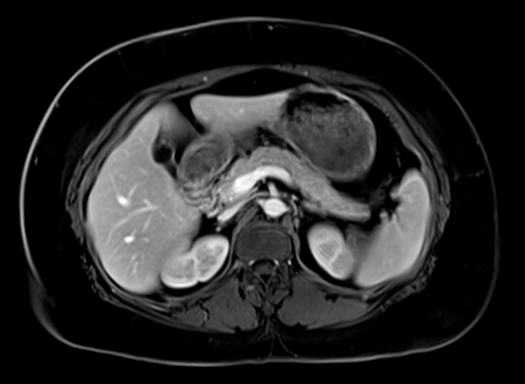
MRI of the liver, axial slice.
T1 fat-sat after contrast, portal venous phase.
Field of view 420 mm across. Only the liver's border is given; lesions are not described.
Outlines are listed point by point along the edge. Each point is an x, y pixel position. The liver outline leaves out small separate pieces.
The liver's border passes through (165, 104) (171, 105) (171, 112) (173, 114) (173, 120) (171, 122) (173, 135) (166, 147) (166, 161) (170, 165) (173, 183) (181, 192) (194, 202) (201, 202) (202, 211) (196, 223) (171, 243) (161, 265) (160, 284) (158, 288) (127, 288) (112, 275) (112, 272) (90, 230) (90, 178) (93, 175) (95, 168) (100, 163) (100, 160) (110, 150) (110, 148) (118, 142) (122, 134) (125, 133) (143, 113) (154, 107) (161, 107). Another part of it: (290, 89) (293, 89) (293, 93) (286, 101) (266, 117) (260, 125) (225, 142) (214, 137) (210, 133) (210, 125) (208, 121) (206, 119) (202, 119) (192, 110) (192, 100) (194, 95) (202, 95) (204, 97) (227, 97) (229, 95) (279, 95).